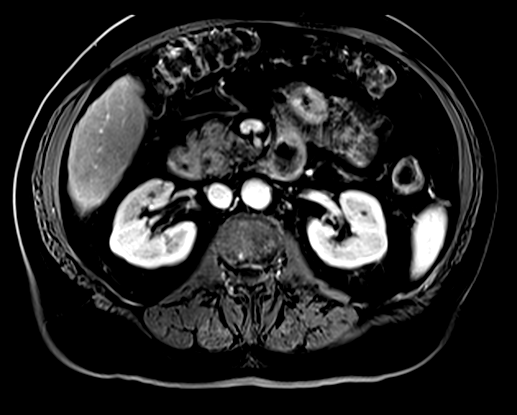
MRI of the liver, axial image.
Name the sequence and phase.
T1 fat-sat after contrast, portal venous phase.
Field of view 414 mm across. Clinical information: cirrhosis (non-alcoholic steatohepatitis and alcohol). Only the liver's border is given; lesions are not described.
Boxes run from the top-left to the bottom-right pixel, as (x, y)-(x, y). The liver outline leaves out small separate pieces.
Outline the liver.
Bounding box of the liver: (71, 76)-(142, 212).